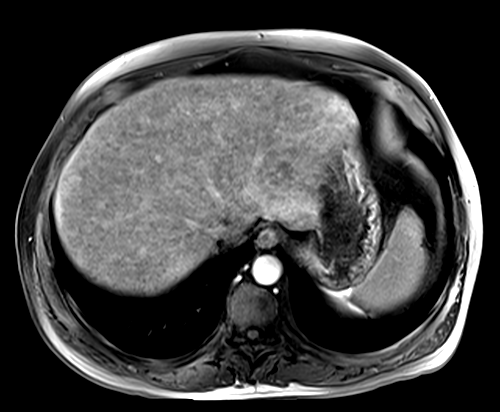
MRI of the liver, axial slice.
T1 fat-sat after contrast, delayed phase.
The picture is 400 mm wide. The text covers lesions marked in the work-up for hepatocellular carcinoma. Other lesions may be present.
There is a 2.8 cm nodule in segment 2. It shows washout in the delayed phase. It is cut away from its widest part here. The radiologist also recorded an enhancing capsule in the delayed phase. On the whole exam it was read as LR-5 (definitely HCC). Diagnosed as hepatocellular carcinoma on imaging.